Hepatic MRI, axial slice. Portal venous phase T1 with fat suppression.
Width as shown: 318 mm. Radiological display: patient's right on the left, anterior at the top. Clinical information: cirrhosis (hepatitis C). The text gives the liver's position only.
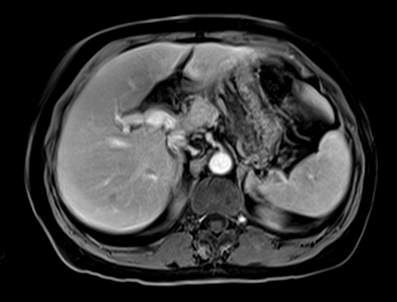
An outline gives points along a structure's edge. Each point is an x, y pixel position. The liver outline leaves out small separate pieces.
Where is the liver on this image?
The outline of the liver runs through 157,44 231,47 265,53 246,58 233,70 227,71 220,77 193,79 184,73 194,52 191,49 186,57 165,77 152,84 143,99 134,108 124,110 114,116 113,123 116,128 122,132 131,133 139,129 153,130 162,127 169,129 191,111 195,101 203,102 211,110 208,117 193,128 184,131 172,129 165,135 166,151 175,160 175,172 166,201 159,212 148,223 136,229 124,232 107,232 89,224 75,210 60,189 57,172 60,135 68,111 77,96 106,63 133,50. A separate part of the liver in this plane: 297,80 307,83 330,104 331,113 333,115 333,121 331,123 328,116 323,111 303,101 299,97 295,89 295,83.